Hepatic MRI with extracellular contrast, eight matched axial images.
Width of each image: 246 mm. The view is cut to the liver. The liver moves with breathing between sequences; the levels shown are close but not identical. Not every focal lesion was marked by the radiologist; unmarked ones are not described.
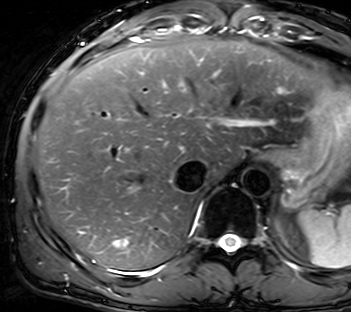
1. T2 fat-sat.
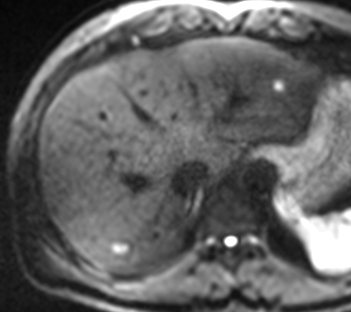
2. DWI at high b-value, b800.
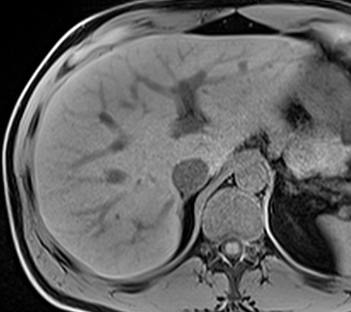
3. Unenhanced T1 fat-sat.
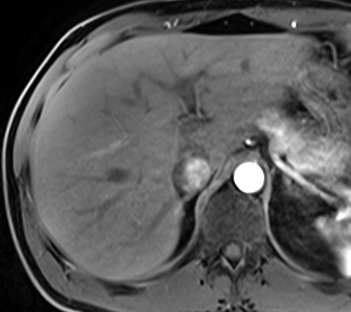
4. Arterial phase, first of three in one breath-hold.
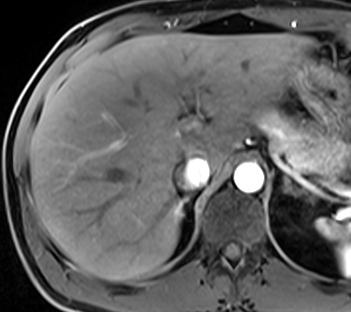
5. Arterial phase, second of three in one breath-hold.
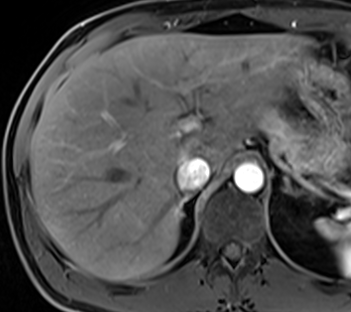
6. Arterial phase, third of three in one breath-hold.
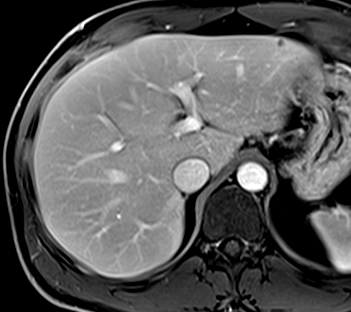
7. Portal venous phase T1 with fat suppression.
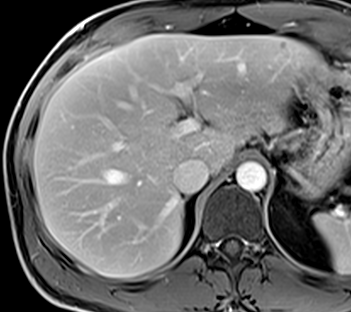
8. Fat-suppressed T1, delayed phase.
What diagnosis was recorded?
No hepatocellular carcinoma was diagnosed in this patient. Chronic liver disease without cirrhosis.